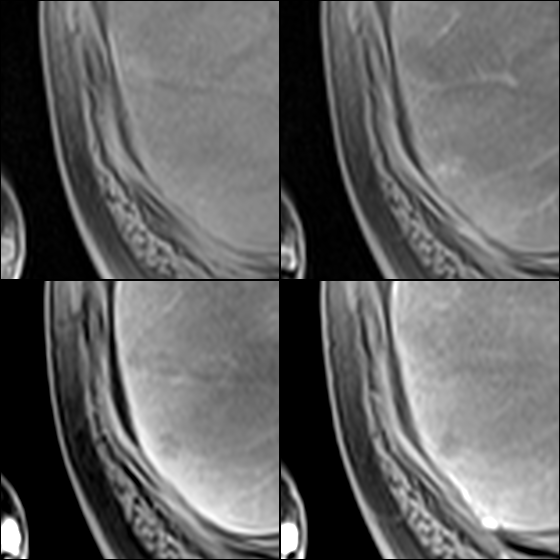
MRI abdomen, liver protocol with extracellular contrast, four enlarged views of one part of the liver in one picture.
Tiles from left to right. Upper row: pre-contrast T1; arterial phase. Lower row: portal venous phase; delayed phase.
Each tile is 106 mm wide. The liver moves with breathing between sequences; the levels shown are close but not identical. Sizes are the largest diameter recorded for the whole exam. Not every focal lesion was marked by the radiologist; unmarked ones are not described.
Description: A 13 mm segment VII nodule is seen. It is hyperenhancing in the arterial phase. It has nearly the same signal as the liver in the portal venous phase and is bordered by an enhancing capsule. It washes out in the delayed phase. It cannot be told from the liver on pre-contrast T1.
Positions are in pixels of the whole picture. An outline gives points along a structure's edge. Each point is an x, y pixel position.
On the arterial phase tile, the outline of the nodule runs through 445,153 457,153 464,160 465,169 460,176 437,175 434,164.
Impression: 13 mm segment VII nodule. LI-RADS category LR-5 (definitely HCC). Diagnosed as hepatocellular carcinoma on imaging.